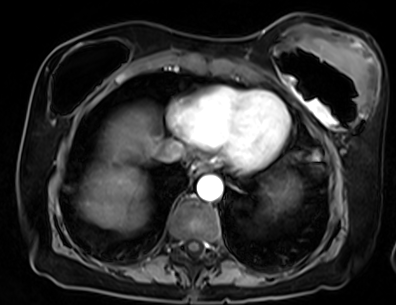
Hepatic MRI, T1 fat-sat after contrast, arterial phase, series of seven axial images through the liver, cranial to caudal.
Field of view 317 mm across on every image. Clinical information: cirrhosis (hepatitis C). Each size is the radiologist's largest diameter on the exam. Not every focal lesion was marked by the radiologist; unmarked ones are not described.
(1/7)
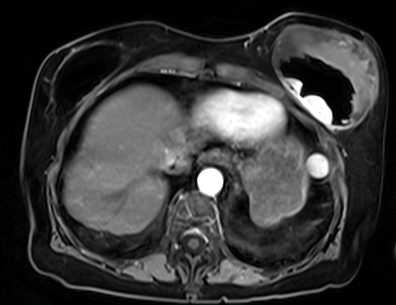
(2/7)
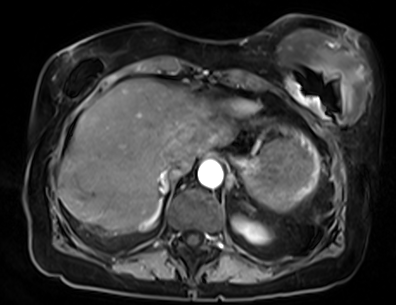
(3/7)
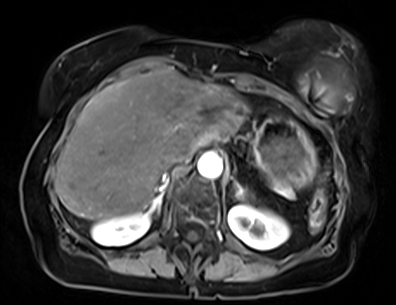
(4/7)
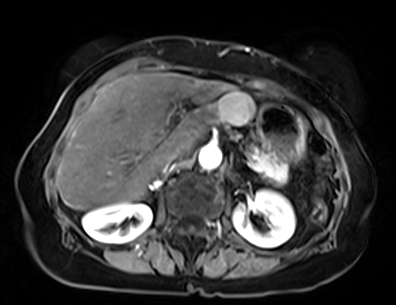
(5/7) A mass of 32 mm in the liver enhances more than the liver in the arterial phase.
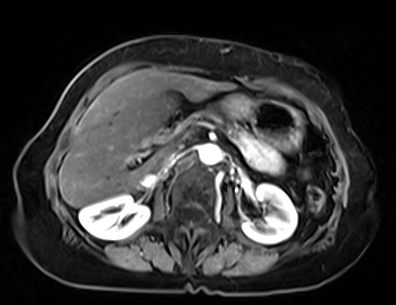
(6/7) The mass is seen again.
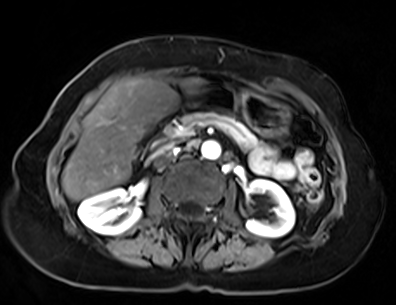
(7/7)
- Impression: Marked on the whole exam (one): mass of 32 mm in the liver, LR-5, biopsy-proven HCC. Recorded pattern: single tumor; Barcelona criteria: early stage. Background liver as recorded for the exam: mild cirrhotic distortion.